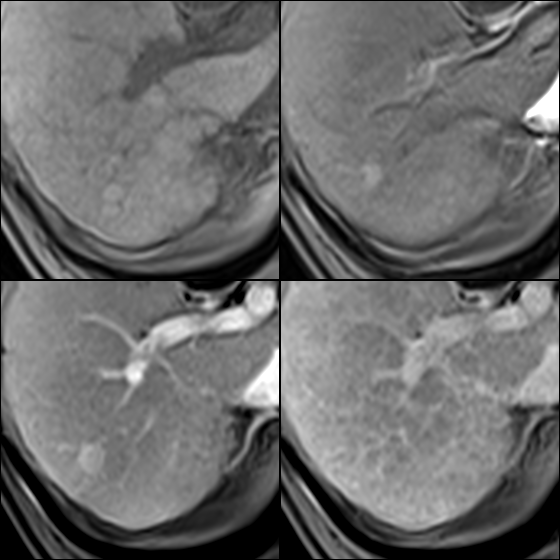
MRI of the liver with an extracellular gadolinium agent, four enlarged views of one part of the liver in one picture.
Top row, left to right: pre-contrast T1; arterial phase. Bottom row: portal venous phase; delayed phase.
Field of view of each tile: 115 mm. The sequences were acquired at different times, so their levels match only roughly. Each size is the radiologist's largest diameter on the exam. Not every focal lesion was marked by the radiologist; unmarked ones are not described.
- Findings: There is a 1.5 cm segment 7 lesion. It enhances more than the liver in the arterial phase. It remains hyperintense to the liver in the portal venous phase without washout. It washes out in the delayed phase and has an enhancing capsule. It has no correlate on pre-contrast T1.
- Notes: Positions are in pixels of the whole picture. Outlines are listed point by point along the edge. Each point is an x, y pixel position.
- Position: Outline of the lesion on the portal venous phase tile: (88, 444) (96, 445) (103, 452) (103, 465) (92, 473) (81, 465) (81, 452).
- Impression: 1.5 cm segment 7 lesion. LR-5 (definitely HCC). Diagnosed as hepatocellular carcinoma on imaging.